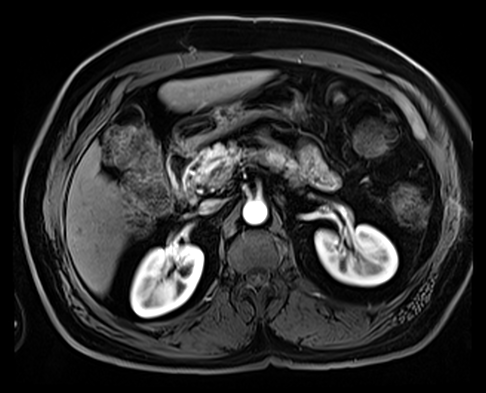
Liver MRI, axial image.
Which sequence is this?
T1 fat-sat after contrast, arterial phase.
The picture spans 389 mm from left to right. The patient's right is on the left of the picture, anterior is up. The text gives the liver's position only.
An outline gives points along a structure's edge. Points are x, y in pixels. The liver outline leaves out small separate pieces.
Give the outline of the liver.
The liver's border passes through (97, 142) (98, 163) (92, 172) (91, 177) (108, 185) (113, 196) (116, 211) (126, 227) (125, 236) (111, 263) (101, 294) (87, 281) (78, 267) (77, 260) (71, 251) (68, 230) (69, 204) (71, 202) (75, 177) (90, 150). A separate part of the liver in this plane: (258, 73) (263, 73) (265, 76) (223, 95) (207, 97) (186, 109) (181, 109) (170, 104) (160, 95) (160, 92) (165, 87) (175, 83) (221, 80) (231, 77) (251, 76).